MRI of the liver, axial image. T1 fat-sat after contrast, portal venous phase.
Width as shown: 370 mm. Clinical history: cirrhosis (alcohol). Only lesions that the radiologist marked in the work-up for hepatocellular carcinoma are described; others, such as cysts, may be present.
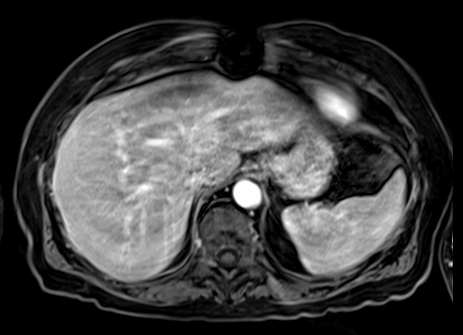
- Findings: Nodule in segments 2 and 4. It is brighter than the liver in the portal venous phase. The radiologist also recorded an enhancing capsule in the portal venous phase. Washout in the portal venous phase was recorded for this lesion but is not obvious on this image.
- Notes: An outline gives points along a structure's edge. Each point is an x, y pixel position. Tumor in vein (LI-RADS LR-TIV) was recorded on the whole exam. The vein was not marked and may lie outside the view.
- Position: Outline of the nodule: (204, 118) (208, 118) (219, 127) (223, 138) (216, 150) (213, 150) (211, 147) (203, 153) (188, 147) (191, 140) (185, 131) (191, 127) (192, 123).